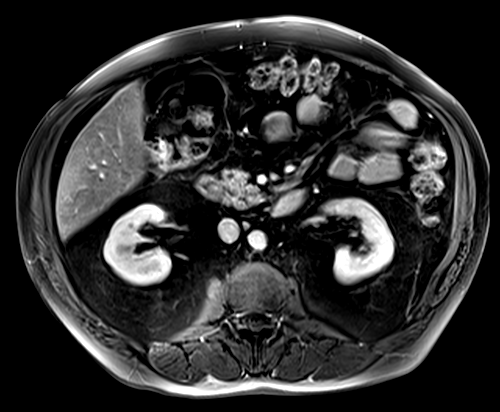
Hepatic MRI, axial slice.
Portal venous phase T1 with fat suppression.
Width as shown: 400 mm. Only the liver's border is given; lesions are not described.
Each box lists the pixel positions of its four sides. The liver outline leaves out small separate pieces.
The liver lies within left=59, top=80, right=145, bottom=235.